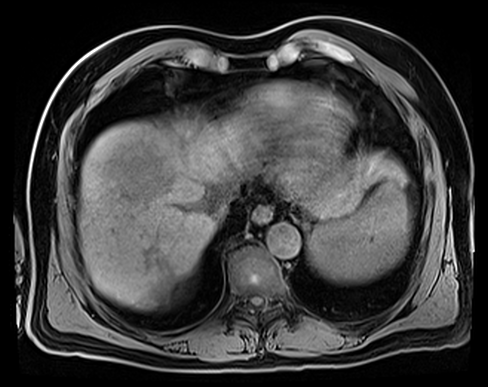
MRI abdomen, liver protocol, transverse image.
Fat-suppressed T1 before contrast.
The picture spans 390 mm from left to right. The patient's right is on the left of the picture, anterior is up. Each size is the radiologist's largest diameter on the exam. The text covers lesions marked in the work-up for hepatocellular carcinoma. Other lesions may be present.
{"findings": "This image shows a mass of 70 mm in segment 8. It is darker than the liver on pre-contrast T1.",
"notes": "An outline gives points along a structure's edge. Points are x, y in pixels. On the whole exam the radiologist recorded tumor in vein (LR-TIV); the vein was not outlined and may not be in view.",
"position": "The outline of the mass runs through (132, 141) (152, 141) (171, 163) (171, 189) (168, 195) (160, 201) (131, 201) (115, 195) (104, 186) (92, 169) (92, 162) (95, 160) (111, 159) (123, 145)."}